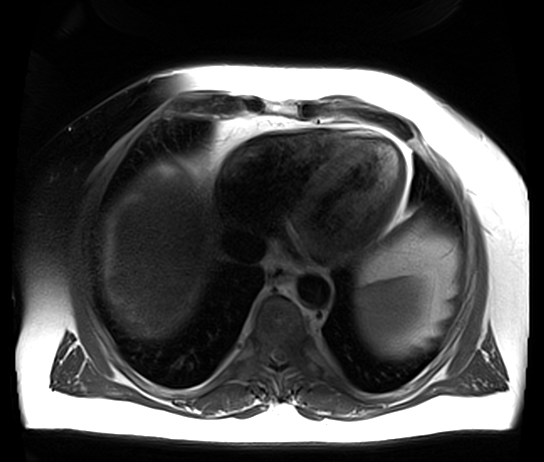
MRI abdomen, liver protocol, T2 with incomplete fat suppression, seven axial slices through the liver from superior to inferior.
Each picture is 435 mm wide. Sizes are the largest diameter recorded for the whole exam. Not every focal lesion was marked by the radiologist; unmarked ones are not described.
1.
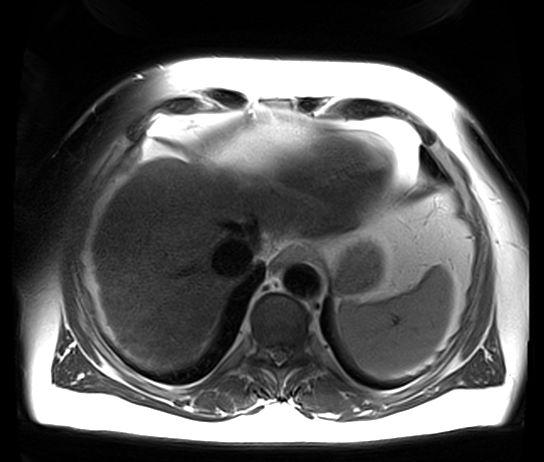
2.
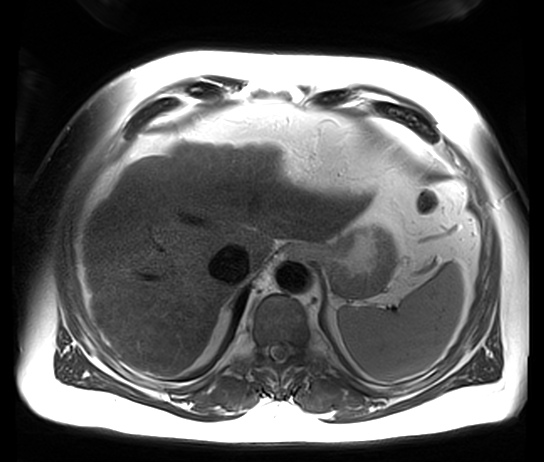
3.
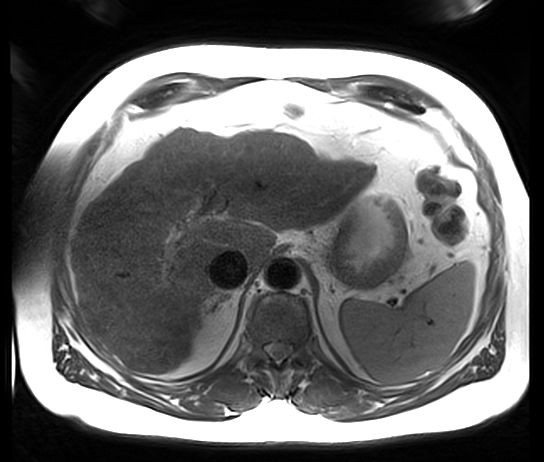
4.
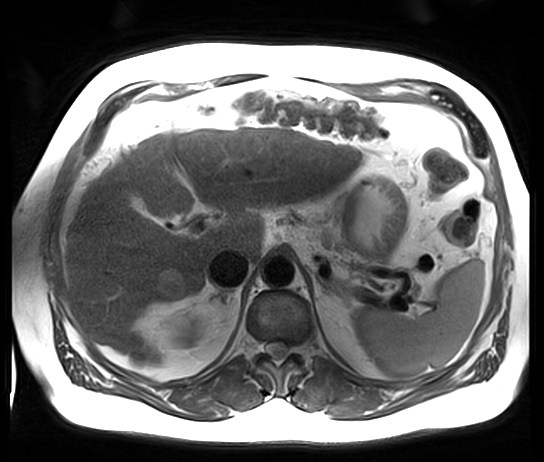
5. A 32 mm segment 6 lesion is mildly hyperintense on T2.
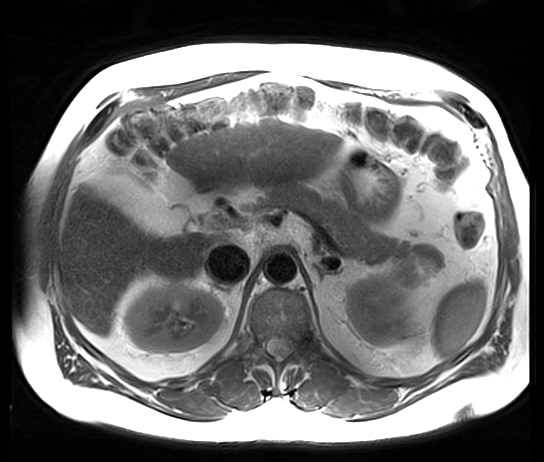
6.
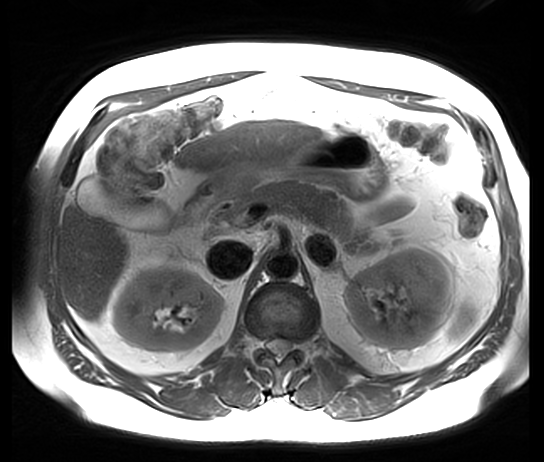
7.
{"impression": "One lesion marked on this exam: 32 mm segment 6 lesion, LR-5, HCC by imaging. Single tumor, early stage by the Barcelona criteria. Known cirrhosis. The radiologist recorded moderate cirrhotic distortion."}